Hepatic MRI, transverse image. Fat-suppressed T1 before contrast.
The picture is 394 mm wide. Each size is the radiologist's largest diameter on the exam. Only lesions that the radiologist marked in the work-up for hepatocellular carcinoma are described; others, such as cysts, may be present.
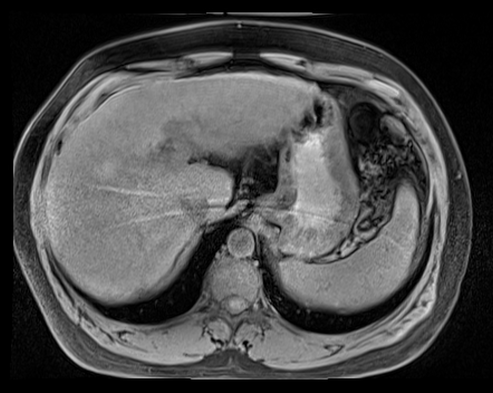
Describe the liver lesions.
A segment VIII lesion is seen. It is about isointense to the liver on pre-contrast T1.
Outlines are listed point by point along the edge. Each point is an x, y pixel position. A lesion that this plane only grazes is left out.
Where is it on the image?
Outline of the lesion: 96,161 105,161 110,165 111,189 104,191 88,189 82,186 81,180 85,176 84,168 87,164 94,163.
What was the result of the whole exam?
With all sequences, the radiologist's category is LR-5 (definitely HCC). Diagnosed as hepatocellular carcinoma on imaging.